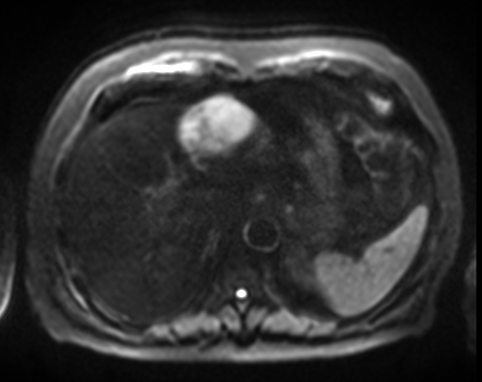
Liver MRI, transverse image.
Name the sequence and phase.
Diffusion-weighted, high b-value, b600.
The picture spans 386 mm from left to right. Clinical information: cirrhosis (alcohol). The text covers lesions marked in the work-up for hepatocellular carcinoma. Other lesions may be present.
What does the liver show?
A 6.2 cm mass in segments 2 and 3 is seen. It is much brighter than the liver on high b-value diffusion.
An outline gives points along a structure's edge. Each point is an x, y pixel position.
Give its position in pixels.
The outline of the mass runs through (215, 95) (233, 97) (251, 110) (255, 114) (253, 126) (243, 139) (217, 154) (196, 154) (180, 144) (178, 140) (178, 125) (182, 117) (193, 106).
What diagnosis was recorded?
On the whole exam it was read as LR-5, definitely HCC. HCC by imaging criteria.